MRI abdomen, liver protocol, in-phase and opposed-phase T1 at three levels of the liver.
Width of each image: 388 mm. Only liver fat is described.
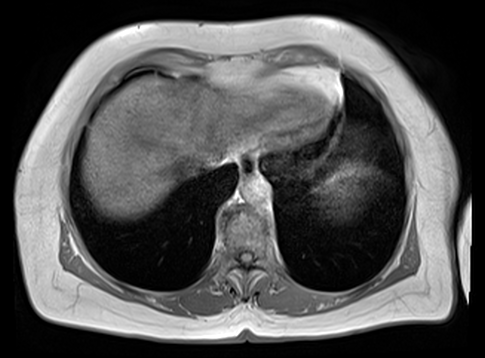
Image 1: In-phase T1.
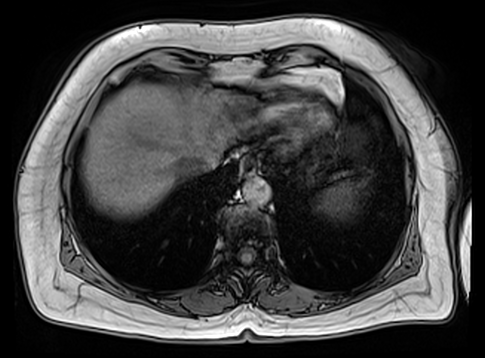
Image 2: Opposed-phase T1.
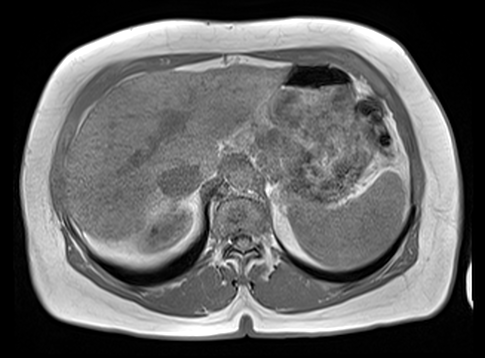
Image 3: T1 in-phase.
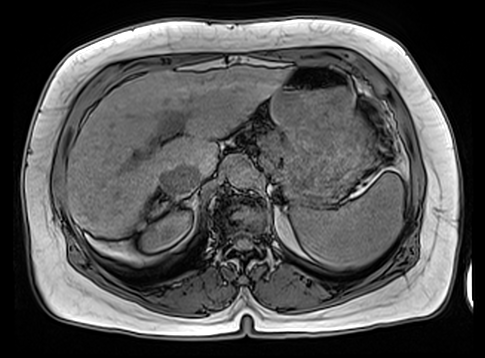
Image 4: Opposed-phase T1.
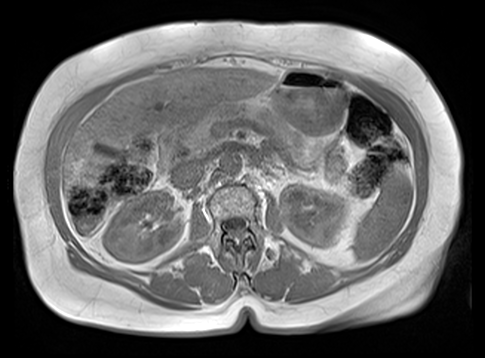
Image 5: In-phase T1.
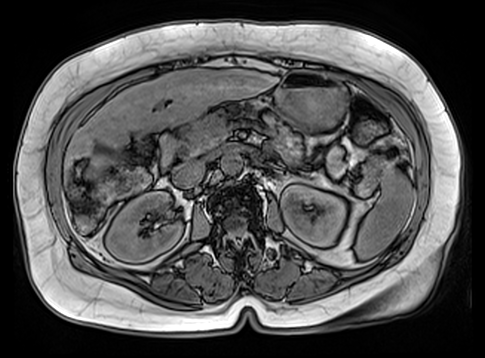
Image 6: Opposed-phase T1.
- Findings: The liver keeps its signal on the opposed-phase images.
- Impression: No hepatic steatosis was recorded.